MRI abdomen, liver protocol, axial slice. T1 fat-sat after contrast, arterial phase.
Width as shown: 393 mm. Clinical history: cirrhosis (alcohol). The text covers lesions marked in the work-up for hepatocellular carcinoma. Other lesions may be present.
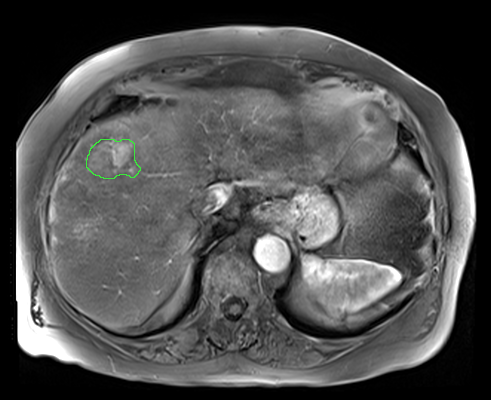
Findings: A 57 mm observation in segment VIII is seen. It enhances more than the liver in the arterial phase. It is cut away from its widest part here.
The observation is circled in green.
Impression: With all sequences, the radiologist's category is LI-RADS LR-5. HCC by imaging criteria.